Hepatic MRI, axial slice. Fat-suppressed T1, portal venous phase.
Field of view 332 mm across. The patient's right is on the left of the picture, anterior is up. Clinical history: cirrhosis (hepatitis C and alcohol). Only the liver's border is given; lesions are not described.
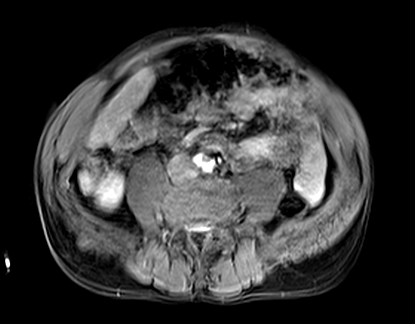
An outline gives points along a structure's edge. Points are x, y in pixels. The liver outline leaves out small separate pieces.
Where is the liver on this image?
The outline of the liver runs through 144,69 147,69 150,72 152,78 150,86 138,102 129,110 125,124 115,131 108,141 95,144 93,142 93,138 95,136 93,129 95,127 96,120 110,103.